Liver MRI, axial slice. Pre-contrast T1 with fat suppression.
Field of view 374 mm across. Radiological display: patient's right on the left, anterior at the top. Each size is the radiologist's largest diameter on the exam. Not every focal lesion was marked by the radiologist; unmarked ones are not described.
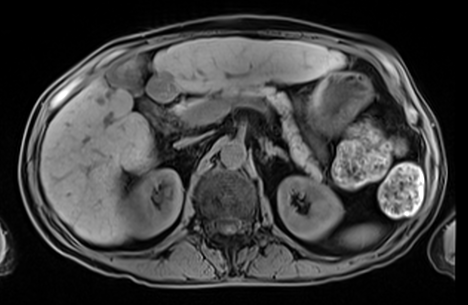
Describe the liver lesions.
A 2.6 cm lesion in segment 3 is seen. It is hypointense on pre-contrast T1.
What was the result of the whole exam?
Reading of the full exam: LR-5 (definitely HCC). Biopsy showed poorly differentiated hepatocellular carcinoma.